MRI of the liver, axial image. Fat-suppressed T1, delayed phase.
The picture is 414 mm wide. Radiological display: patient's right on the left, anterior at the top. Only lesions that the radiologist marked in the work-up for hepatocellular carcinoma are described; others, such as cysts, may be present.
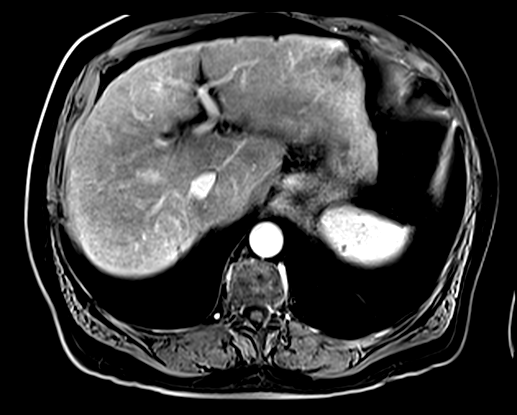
This image shows a 28 mm segment VII lesion. It has nearly the same signal as the liver in the delayed phase. Washout in the delayed phase was recorded for this lesion and is subtle at most on this image. Reading of the full exam: LR-5 (definitely HCC). Biopsy: well differentiated hepatocellular carcinoma.